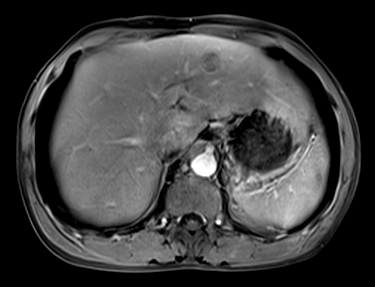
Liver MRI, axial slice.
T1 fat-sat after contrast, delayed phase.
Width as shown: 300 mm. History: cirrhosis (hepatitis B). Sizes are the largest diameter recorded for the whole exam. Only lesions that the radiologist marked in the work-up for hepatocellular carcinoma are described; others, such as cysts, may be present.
Nodule of 18 mm in segment II. It is darker than the liver in the delayed phase (washout). An enhancing capsule in the delayed phase was recorded for this lesion. Reading of the full exam: LI-RADS category LR-5 (definitely HCC). HCC by imaging criteria.